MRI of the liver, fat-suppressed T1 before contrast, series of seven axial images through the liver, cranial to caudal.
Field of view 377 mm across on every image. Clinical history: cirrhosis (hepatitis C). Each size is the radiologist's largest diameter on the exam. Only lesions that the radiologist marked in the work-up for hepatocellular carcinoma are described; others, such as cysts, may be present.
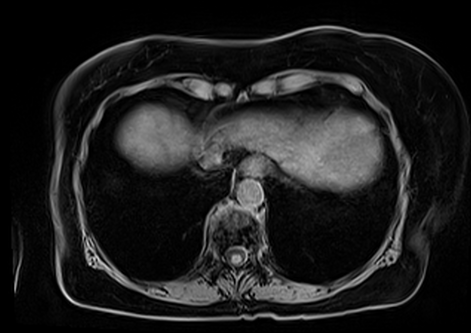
Image 1 of 7
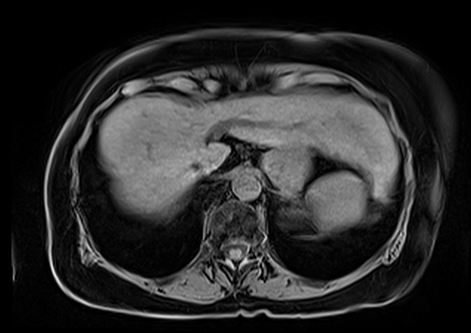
Image 2 of 7
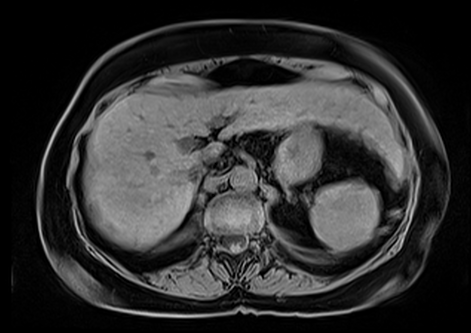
Image 3 of 7: A 16 mm segment VIII lesion is hypointense on pre-contrast T1.
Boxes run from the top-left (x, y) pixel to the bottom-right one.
Bounding box of the lesion: (151, 164) to (160, 175).
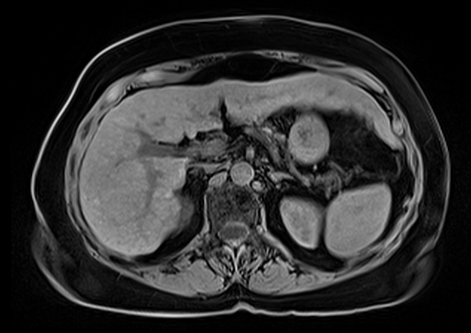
Image 4 of 7
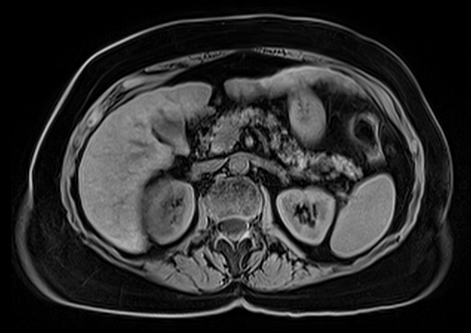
Image 5 of 7
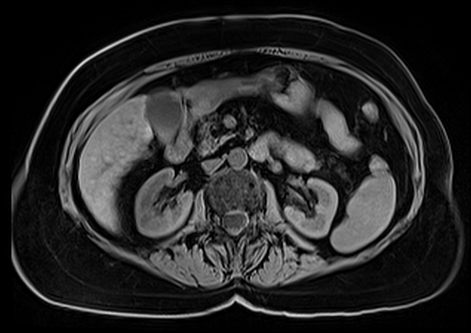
Image 6 of 7
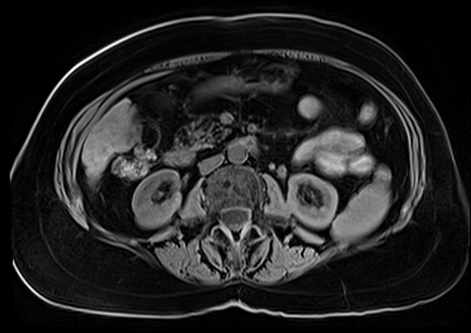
Image 7 of 7
{"impression": "Marked on the whole exam (one): 16 mm segment VIII lesion, recorded as HCC. Recorded pattern: single tumor; Barcelona criteria: very early stage. Background liver as recorded for the exam: mild cirrhotic distortion."}